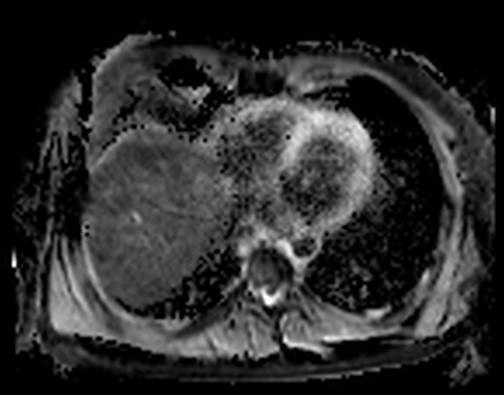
Liver MRI, apparent diffusion coefficient map, series of seven axial images through the liver, cranial to caudal.
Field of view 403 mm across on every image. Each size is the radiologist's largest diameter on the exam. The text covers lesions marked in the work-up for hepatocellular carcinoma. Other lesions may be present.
Image 1 of 7
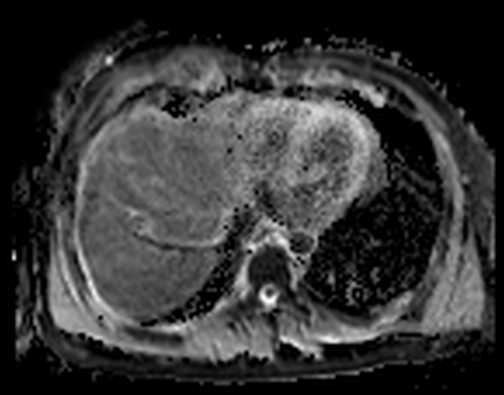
Image 2 of 7
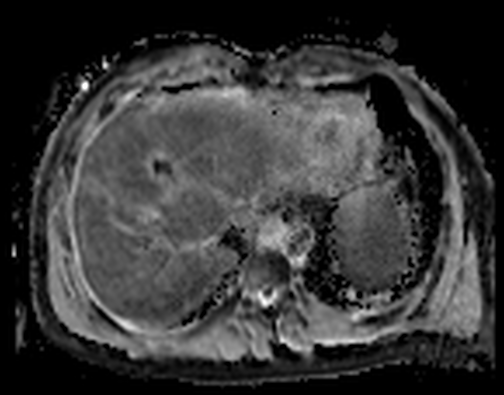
Image 3 of 7
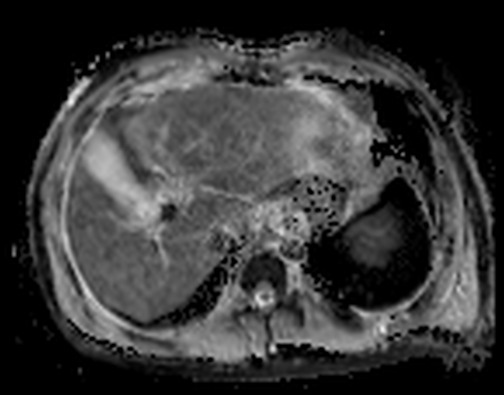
Image 4 of 7
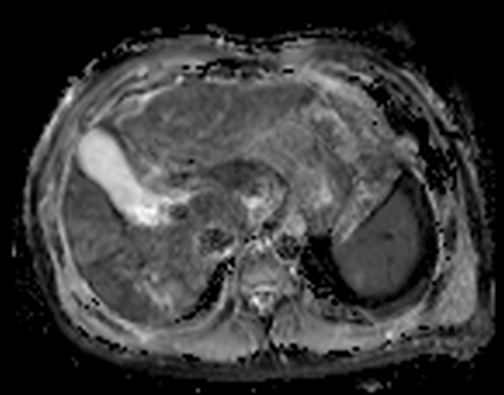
Image 5 of 7
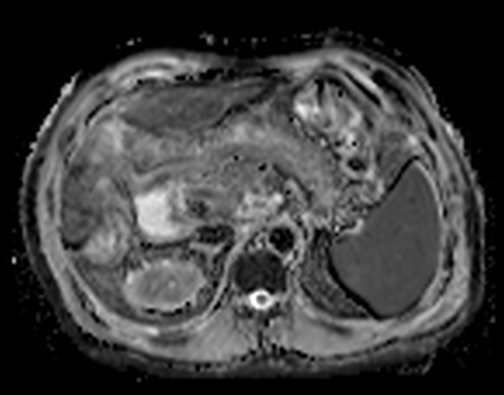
Image 6 of 7
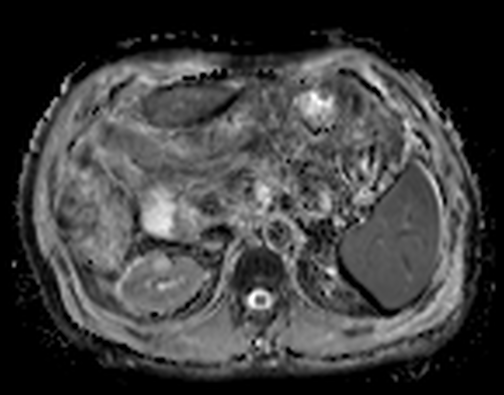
Image 7 of 7
No hepatocellular carcinoma was diagnosed in this patient. Background: cirrhosis.